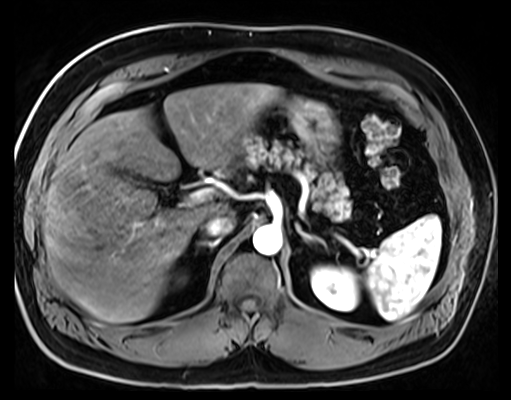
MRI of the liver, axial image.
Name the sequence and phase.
T1 fat-sat after contrast, arterial phase.
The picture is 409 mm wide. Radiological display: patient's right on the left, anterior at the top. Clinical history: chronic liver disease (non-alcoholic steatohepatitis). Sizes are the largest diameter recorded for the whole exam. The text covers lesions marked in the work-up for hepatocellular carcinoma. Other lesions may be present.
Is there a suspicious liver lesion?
No hepatocellular carcinoma was diagnosed in this patient.
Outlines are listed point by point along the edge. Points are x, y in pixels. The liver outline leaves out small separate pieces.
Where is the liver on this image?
The liver's border passes through 146,107 151,108 160,143 175,154 178,160 178,172 175,176 169,179 156,179 127,164 119,163 112,169 112,175 125,183 137,185 150,191 154,198 153,205 157,211 167,210 189,212 213,206 217,207 217,209 211,215 201,219 195,226 186,244 169,265 154,302 147,312 144,315 130,319 113,319 99,315 86,308 69,295 61,285 52,264 47,245 48,199 51,184 63,159 93,126 109,116. Another part of it: 229,85 271,86 277,88 280,92 277,97 258,114 241,140 233,161 228,165 195,163 186,155 181,146 166,112 166,102 171,96 176,94.